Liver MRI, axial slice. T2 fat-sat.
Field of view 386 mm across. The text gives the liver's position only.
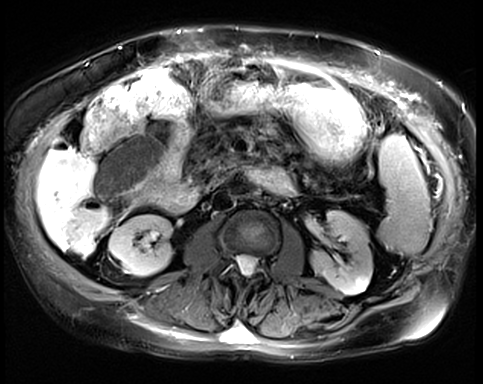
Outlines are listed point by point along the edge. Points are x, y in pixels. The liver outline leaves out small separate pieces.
The liver's border passes through (141, 135) (152, 135) (163, 143) (163, 149) (152, 164) (149, 172) (133, 183) (130, 183) (113, 193) (106, 193) (97, 189) (95, 187) (95, 180) (100, 172) (104, 160) (115, 152) (129, 138).